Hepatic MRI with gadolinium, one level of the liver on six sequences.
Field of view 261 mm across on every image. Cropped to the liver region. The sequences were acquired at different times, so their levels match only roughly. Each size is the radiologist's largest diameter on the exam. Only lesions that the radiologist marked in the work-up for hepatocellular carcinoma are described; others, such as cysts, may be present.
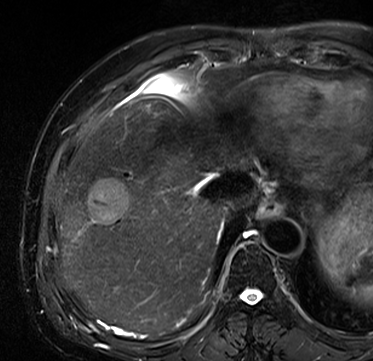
Image 1 of 6: T2 with fat suppression. A 37 mm segment 8 observation is brighter than the liver on T2.
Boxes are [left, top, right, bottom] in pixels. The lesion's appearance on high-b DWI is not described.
Position of the 37 mm observation in segment 8: [87, 177, 128, 222].
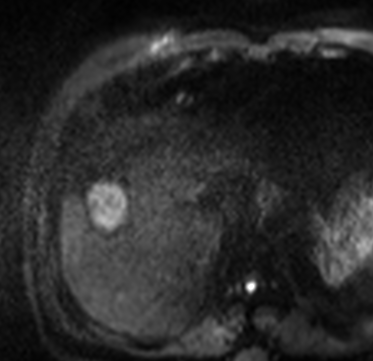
Image 2 of 6: DWI at high b-value (b = 600 s/mm²).
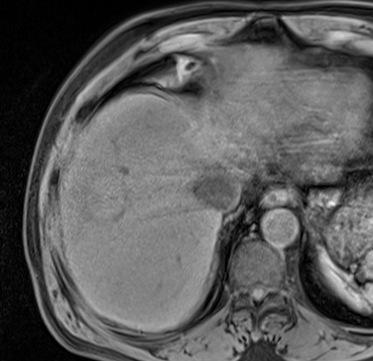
Image 3 of 6: Fat-suppressed T1 before contrast. The 37 mm observation in segment 8 is about isointense to the liver on pre-contrast T1. Bounding box of the 37 mm observation in segment 8: [88, 177, 122, 222].
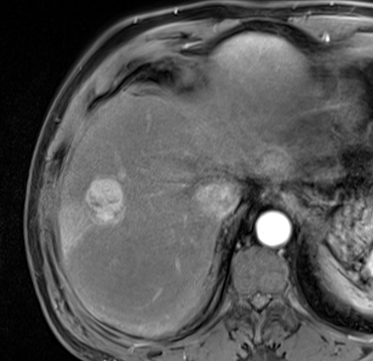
Image 4 of 6: Fat-suppressed T1, arterial phase. The 37 mm observation in segment 8 shows arterial phase hyperenhancement. Position of the 37 mm observation in segment 8: [86, 179, 123, 219].
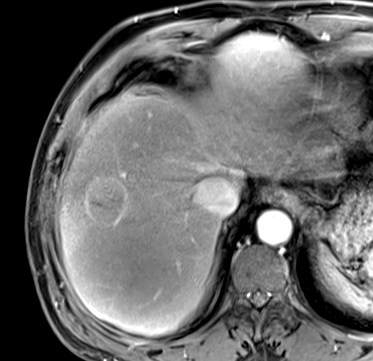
Image 5 of 6: T1 fat-sat after contrast, portal venous phase. The 37 mm observation in segment 8 is about isointense to the liver in the portal venous phase and is bordered by an enhancing capsule. Bounding box of the 37 mm observation in segment 8: [85, 178, 125, 226].
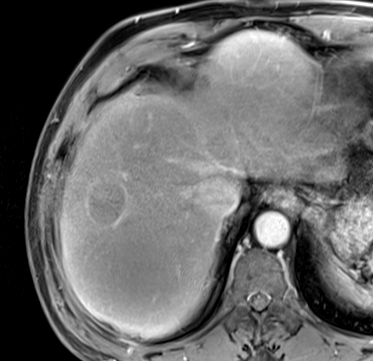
Image 6 of 6: T1 fat-sat after contrast, delayed phase. The 37 mm observation in segment 8 washes out in the delayed phase and is bordered by an enhancing capsule. Bounding box of the 37 mm observation in segment 8: [86, 179, 124, 227].
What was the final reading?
Observation of 37 mm in segment 8. LI-RADS category LR-5 (definitely HCC). Tissue diagnosis: moderately differentiated HCC. A further observation of 21 mm in segment 8 is also in view (LR-5, HCC by imaging).